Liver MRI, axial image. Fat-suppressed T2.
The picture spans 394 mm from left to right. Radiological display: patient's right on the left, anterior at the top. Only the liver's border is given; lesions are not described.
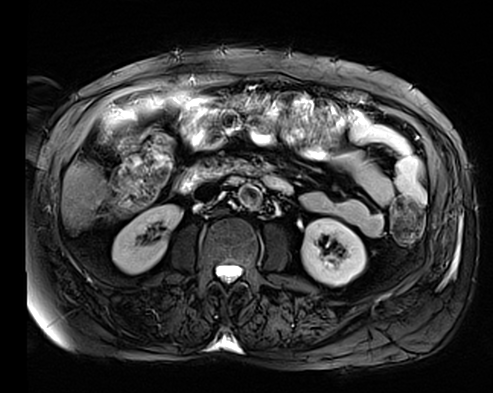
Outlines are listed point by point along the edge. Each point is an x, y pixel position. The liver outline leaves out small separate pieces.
Liver outline: 73,165 85,165 90,167 97,174 101,184 101,191 91,208 90,216 81,228 71,228 64,216 65,178.